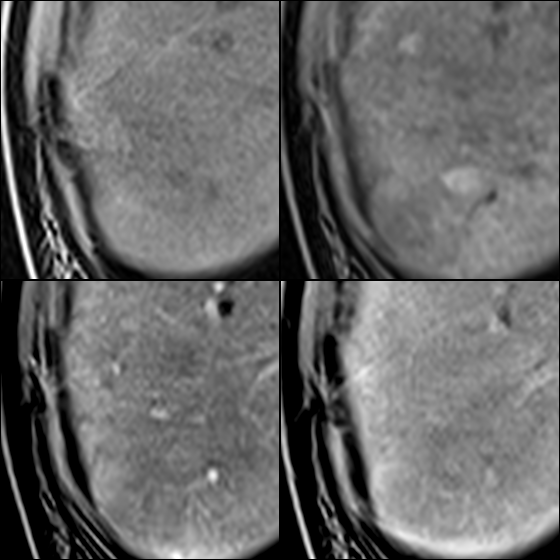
MRI abdomen, liver protocol with gadolinium, a panel of four enlarged axial views of the same region.
Top row, left to right: pre-contrast T1; arterial phase. Bottom row: portal venous phase; delayed phase.
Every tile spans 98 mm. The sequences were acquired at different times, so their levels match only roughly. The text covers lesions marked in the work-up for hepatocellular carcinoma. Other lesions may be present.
There is a 13 mm lesion in segment 7. It is darker than the liver on pre-contrast T1. It shows arterial phase hyperenhancement. It does not wash out in the portal venous phase and shows no capsule. It has no correlate in the delayed phase.
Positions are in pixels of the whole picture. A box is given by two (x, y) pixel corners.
Position of the lesion on the portal venous phase tile: (167, 448)-(190, 470). Position of the lesion on the arterial phase tile: (447, 168)-(478, 193). LI-RADS category LR-2 (probably benign). Final label: hemangioma.